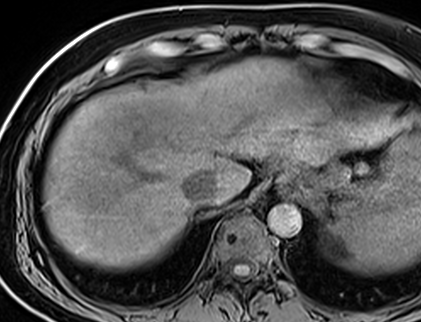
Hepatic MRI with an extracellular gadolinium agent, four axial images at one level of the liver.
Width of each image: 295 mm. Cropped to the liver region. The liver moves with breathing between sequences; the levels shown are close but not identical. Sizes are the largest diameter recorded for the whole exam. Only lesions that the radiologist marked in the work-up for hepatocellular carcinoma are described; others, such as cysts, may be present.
1. Fat-suppressed T1 before contrast. A 3.7 cm segment 2 observation has nearly the same signal as the liver on pre-contrast T1.
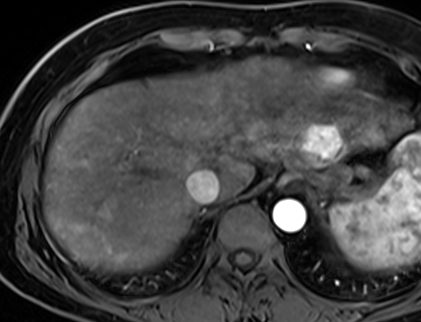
2. Arterial phase T1 with fat suppression. The observation enhances more than the liver in the arterial phase.
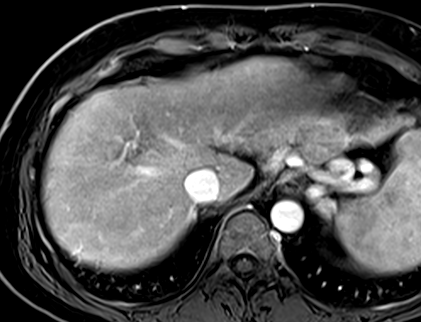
3. T1 fat-sat after contrast, portal venous phase. The observation is brighter than the liver in the portal venous phase and has no enhancing capsule.
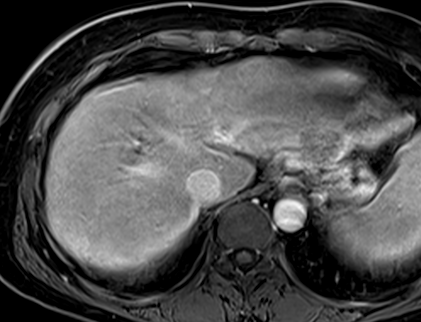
4. Delayed phase T1 with fat suppression. The observation shows subtle washout in the delayed phase.
- Impression: 3.7 cm segment 2 observation. Major LI-RADS features recorded: arterial phase hyperenhancement and washout. LI-RADS LR-5. HCC by imaging criteria.